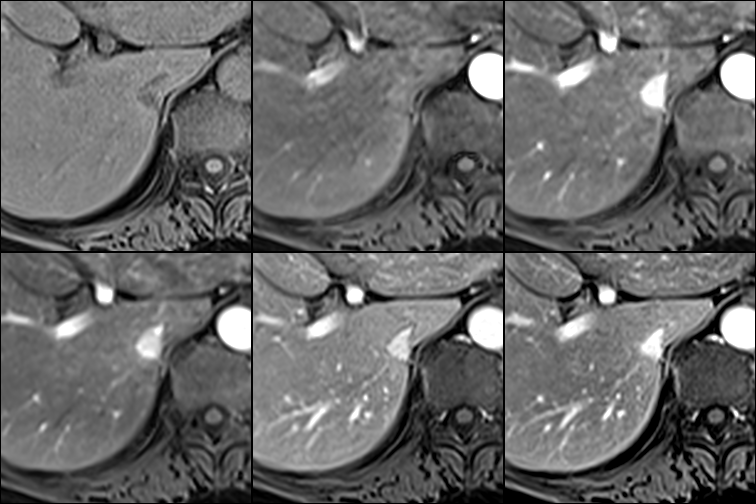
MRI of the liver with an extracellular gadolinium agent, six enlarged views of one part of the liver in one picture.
Tiles from left to right. Upper row: pre-contrast T1; arterial phase, first of three in one breath-hold; arterial phase, second of three in one breath-hold. Lower row: third of three arterial acquisitions; portal venous phase; delayed phase.
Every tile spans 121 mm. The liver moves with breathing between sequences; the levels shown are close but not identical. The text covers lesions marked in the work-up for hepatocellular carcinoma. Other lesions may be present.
IMPRESSION: No HCC was found on this exam. No cirrhosis was recorded.